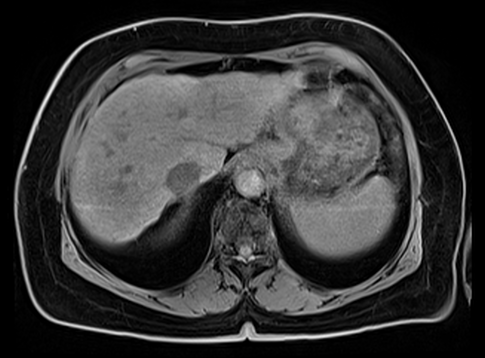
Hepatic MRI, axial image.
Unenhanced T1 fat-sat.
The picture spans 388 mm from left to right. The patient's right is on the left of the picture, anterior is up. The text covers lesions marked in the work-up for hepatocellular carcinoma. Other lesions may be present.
Findings: A 16 mm lesion in segment 4 is seen. It is slightly brighter than the liver on pre-contrast T1.
Impression: Reading of the full exam: LI-RADS LR-3. The radiologist's working diagnosis was a dysplastic nodule.